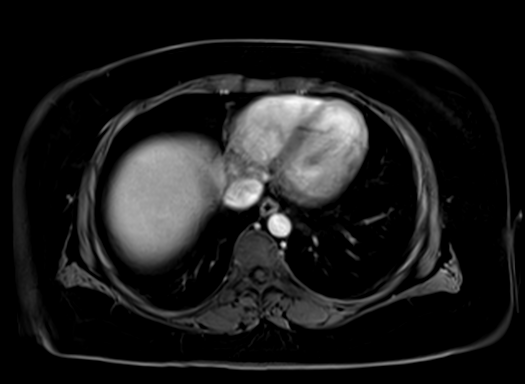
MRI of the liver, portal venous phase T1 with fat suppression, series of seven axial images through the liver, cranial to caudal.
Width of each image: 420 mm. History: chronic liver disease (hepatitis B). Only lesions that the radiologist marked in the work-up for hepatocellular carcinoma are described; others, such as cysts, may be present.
(1/7)
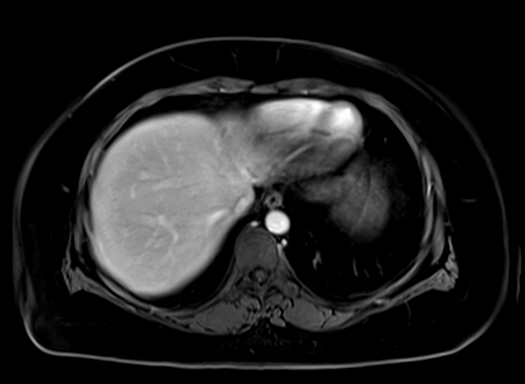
(2/7)
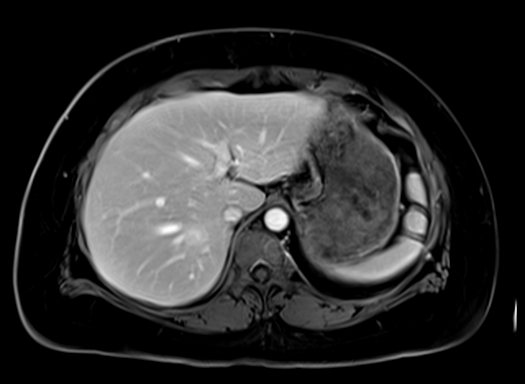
(3/7) A 21 mm lesion in segment VII is brighter than the liver in the portal venous phase and has no enhancing capsule.
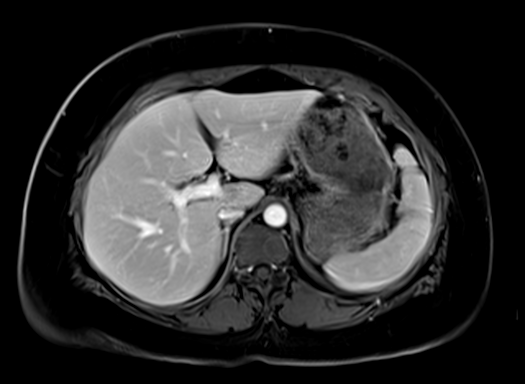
(4/7)
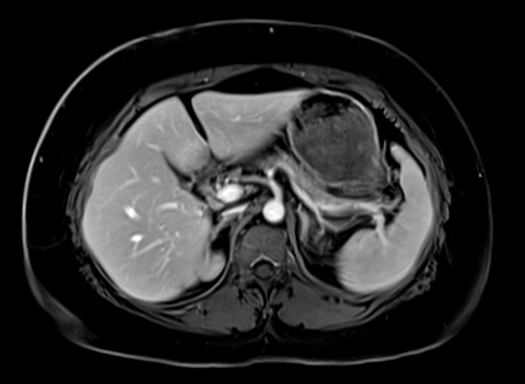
(5/7) A lesion of 14 mm in segment V is darker than the liver in the portal venous phase and has no enhancing capsule.
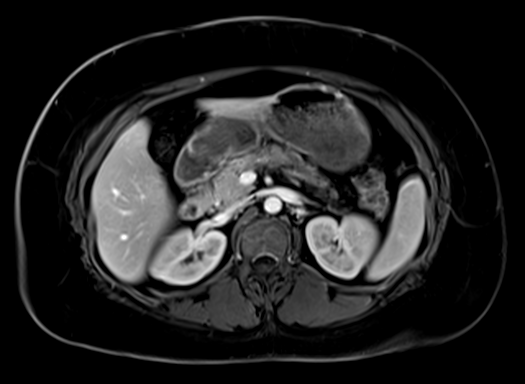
(6/7)
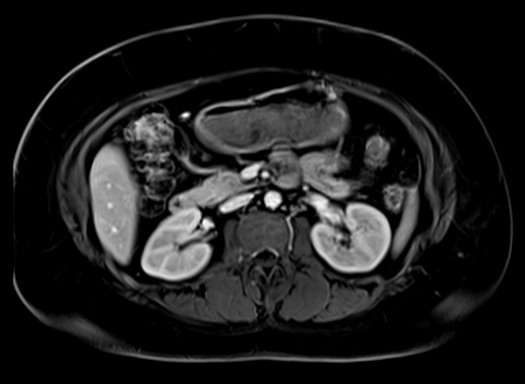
(7/7)
IMPRESSION: Marked on the whole exam (two): 21 mm segment VII lesion, LR-5, biopsy-proven HCC; 14 mm segment V lesion, LR-2, hemangioma. Single tumor, early stage by the Barcelona criteria. The radiologist recorded no cirrhotic distortion.